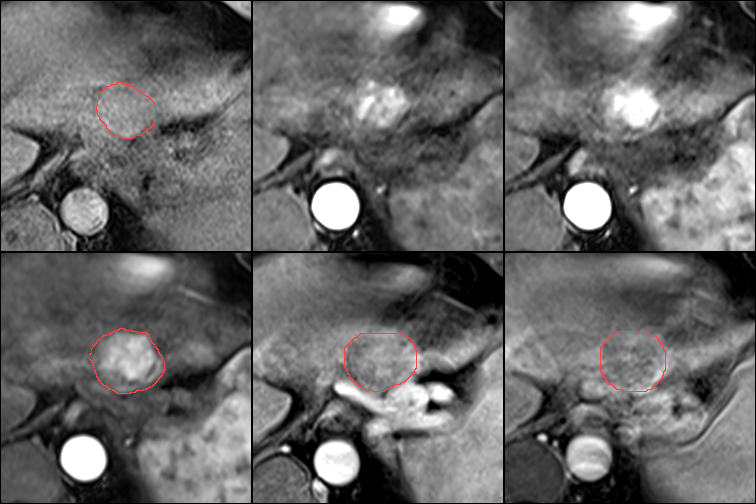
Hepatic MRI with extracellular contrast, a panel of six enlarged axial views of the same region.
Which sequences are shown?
Top row, left to right: pre-contrast T1; first of three arterial acquisitions; second of three arterial acquisitions. Bottom row: third of three arterial acquisitions; portal venous phase; delayed phase.
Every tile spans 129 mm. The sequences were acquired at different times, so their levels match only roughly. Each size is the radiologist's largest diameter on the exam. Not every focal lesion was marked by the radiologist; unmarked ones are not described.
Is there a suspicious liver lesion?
This image shows a 37 mm segment II mass. It has nearly the same signal as the liver on pre-contrast T1. It shows arterial phase hyperenhancement. It is brighter than the liver in the portal venous phase and shows no capsule. It is about isointense to the liver in the delayed phase. Washout was recorded for this lesion and is subtle at most on these views.
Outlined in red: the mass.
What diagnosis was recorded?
37 mm mass in segment II. LI-RADS category LR-5 (definitely HCC). Diagnosed as hepatocellular carcinoma on imaging.